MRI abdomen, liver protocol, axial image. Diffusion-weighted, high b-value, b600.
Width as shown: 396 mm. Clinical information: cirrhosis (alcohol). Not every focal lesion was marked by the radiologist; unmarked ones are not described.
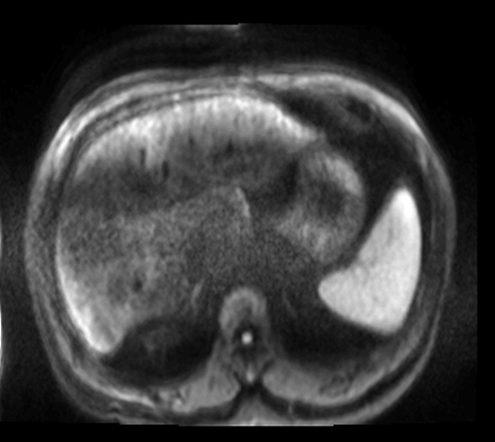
This patient had no HCC.